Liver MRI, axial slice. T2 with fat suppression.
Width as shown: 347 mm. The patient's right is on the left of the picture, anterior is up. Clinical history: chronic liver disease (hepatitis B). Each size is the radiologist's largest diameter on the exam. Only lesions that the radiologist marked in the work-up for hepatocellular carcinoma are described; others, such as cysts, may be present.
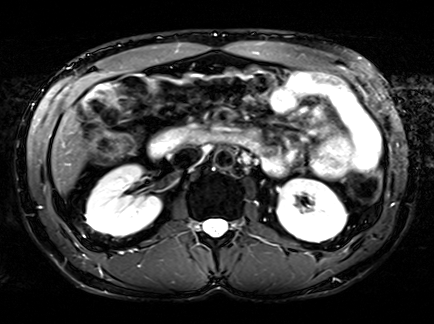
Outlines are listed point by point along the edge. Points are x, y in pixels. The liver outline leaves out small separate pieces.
The liver's border passes through 67,114 76,127 79,144 84,157 84,164 69,188 65,191 61,191 54,178 52,156 57,134 59,133 62,122.